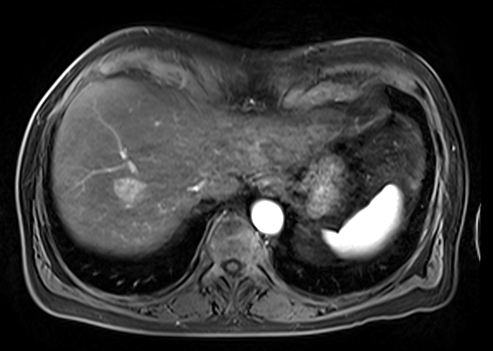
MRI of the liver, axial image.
Fat-suppressed T1, arterial phase.
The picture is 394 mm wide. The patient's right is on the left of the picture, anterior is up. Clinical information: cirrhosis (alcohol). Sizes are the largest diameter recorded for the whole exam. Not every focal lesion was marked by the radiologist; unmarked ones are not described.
{"findings": "There is a 30 mm segment 7 lesion. It is hyperenhancing in the arterial phase.",
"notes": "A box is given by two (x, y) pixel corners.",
"position": "Position of the lesion: (116, 181)-(147, 204)."}